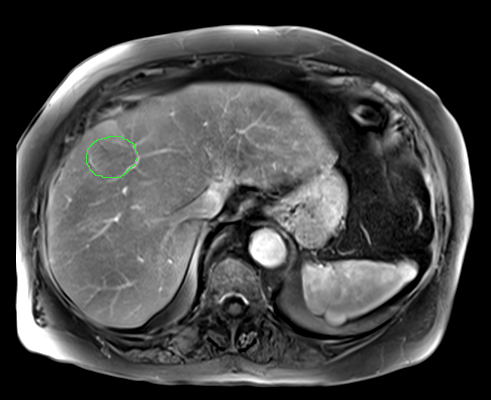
MRI abdomen, liver protocol, axial image.
T1 fat-sat after contrast, portal venous phase.
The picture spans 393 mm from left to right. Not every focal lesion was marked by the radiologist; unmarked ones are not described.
Description: There is a lesion of 57 mm in segment VIII. It shows subtle washout in the portal venous phase. This slice passes off its center. The radiologist also recorded an enhancing capsule in the portal venous phase.
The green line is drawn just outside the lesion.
Conclusion: With all sequences, the radiologist's category is LR-5 (definitely HCC). Diagnosed as hepatocellular carcinoma on imaging.